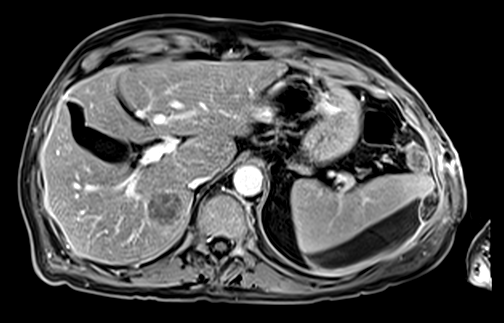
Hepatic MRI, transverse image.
Delayed phase T1 with fat suppression.
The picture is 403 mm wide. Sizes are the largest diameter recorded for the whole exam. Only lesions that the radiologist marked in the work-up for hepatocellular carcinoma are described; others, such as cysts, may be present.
{"findings": "An observation of 35 mm in segment VII is seen. It shows washout in the delayed phase and is bordered by an enhancing capsule.",
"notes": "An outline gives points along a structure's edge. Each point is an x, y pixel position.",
"position": "The outline of the observation runs through (159, 190) (172, 191) (182, 199) (184, 203) (185, 216) (184, 220) (180, 224) (158, 224) (151, 219) (151, 217) (146, 212) (146, 201).", "impression": "Reading of the full exam: LI-RADS LR-5. Biopsy showed well differentiated hepatocellular carcinoma."}